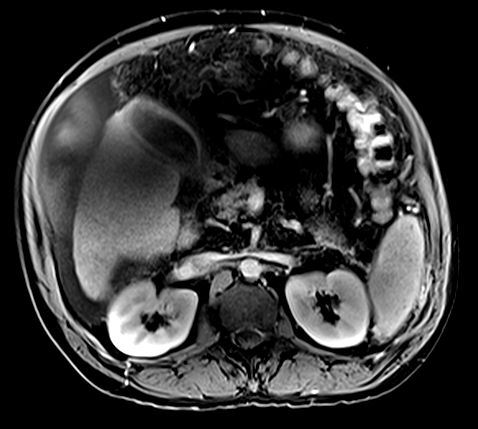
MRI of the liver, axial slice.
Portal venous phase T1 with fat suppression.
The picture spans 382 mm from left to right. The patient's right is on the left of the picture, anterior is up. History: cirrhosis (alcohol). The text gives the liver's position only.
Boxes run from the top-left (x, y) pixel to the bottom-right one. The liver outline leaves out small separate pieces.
Bounding box of the liver: (77, 115) to (176, 295).